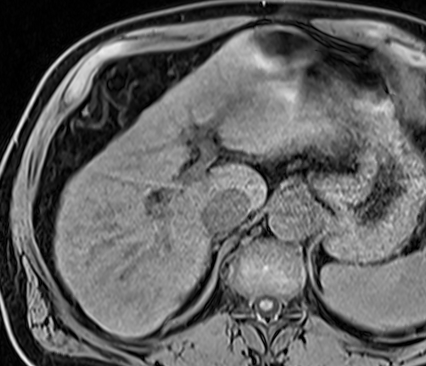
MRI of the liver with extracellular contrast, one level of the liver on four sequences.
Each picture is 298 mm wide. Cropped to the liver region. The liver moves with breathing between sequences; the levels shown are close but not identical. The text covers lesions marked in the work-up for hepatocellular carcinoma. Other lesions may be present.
1. Fat-suppressed T1 before contrast. The lesion of 2.1 cm in segment VI is not visible on pre-contrast T1.
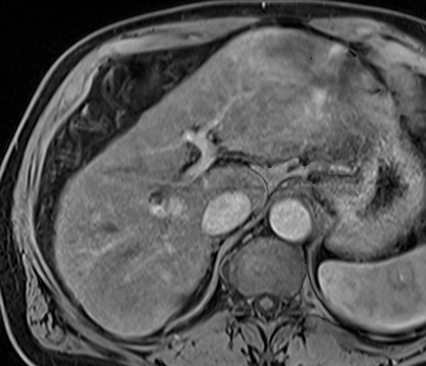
2. Fat-suppressed T1, arterial phase. The lesion shows arterial phase hyperenhancement.
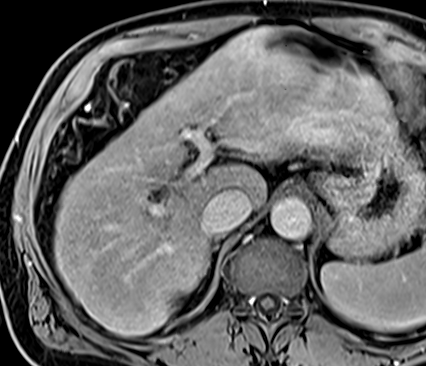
3. Portal venous phase T1 with fat suppression. The lesion is partly darker than the liver in the portal venous phase (subtle washout).
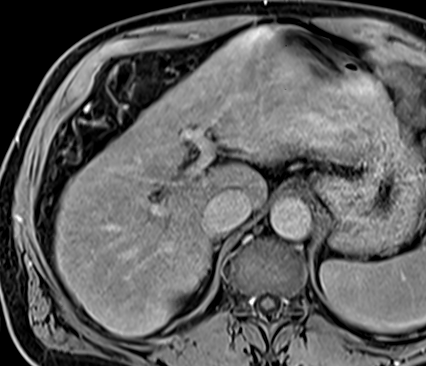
4. Delayed phase T1 with fat suppression. The lesion is partly darker than the liver in the delayed phase (subtle washout) and has an enhancing capsule.
Summary: Lesion of 2.1 cm in segment VI. LI-RADS LR-5. Biopsy showed well differentiated hepatocellular carcinoma.